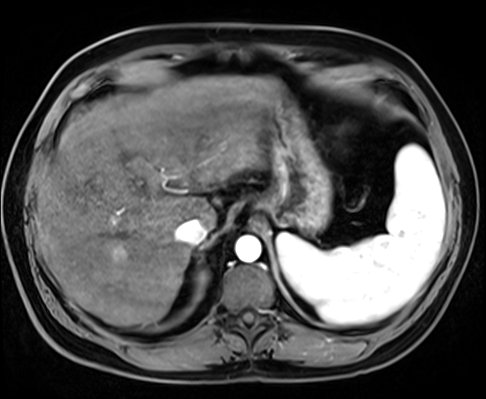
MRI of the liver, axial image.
Arterial phase T1 with fat suppression.
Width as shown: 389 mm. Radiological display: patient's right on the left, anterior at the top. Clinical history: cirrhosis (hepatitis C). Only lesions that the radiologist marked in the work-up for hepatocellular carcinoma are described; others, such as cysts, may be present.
There is a 2.9 cm segment VII lesion. It enhances more than the liver in the arterial phase. This slice passes off its center.
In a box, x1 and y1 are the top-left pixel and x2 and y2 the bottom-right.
Position of the lesion: x1=113 y1=245 x2=127 y2=260.